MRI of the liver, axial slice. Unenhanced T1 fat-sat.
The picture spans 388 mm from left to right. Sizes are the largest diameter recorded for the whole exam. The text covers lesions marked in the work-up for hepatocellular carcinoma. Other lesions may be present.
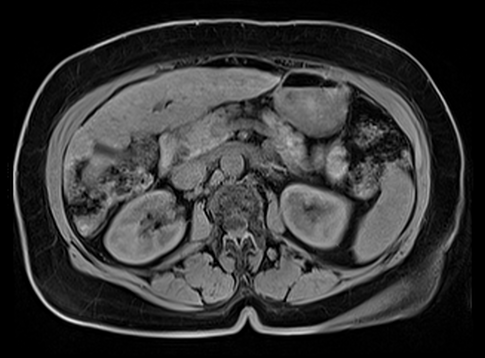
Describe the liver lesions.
This image shows a 30 mm mass in segment V. It has nearly the same signal as the liver on pre-contrast T1. This slice passes off its center.
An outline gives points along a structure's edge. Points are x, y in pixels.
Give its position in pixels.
Outline of the mass: 95,157 106,160 107,166 95,178 94,181 86,182 81,174 92,161 92,158.
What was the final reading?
With all sequences, the radiologist's category is LR-5, definitely HCC. Biopsy showed well differentiated hepatocellular carcinoma.